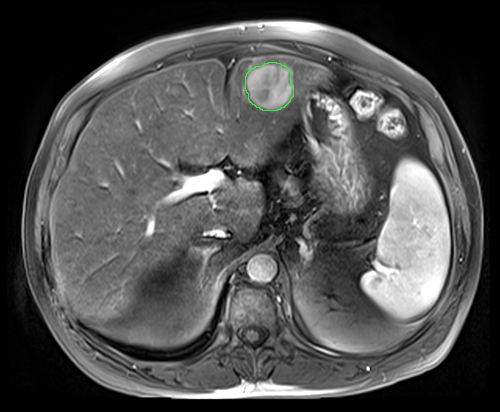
Hepatic MRI, axial image.
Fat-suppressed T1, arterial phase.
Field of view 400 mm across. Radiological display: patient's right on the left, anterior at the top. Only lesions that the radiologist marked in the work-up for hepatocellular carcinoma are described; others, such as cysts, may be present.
This image shows a 42 mm lesion in segment 3. It shows arterial phase hyperenhancement.
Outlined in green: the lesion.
On the whole exam it was read as LI-RADS LR-5. Diagnosed as hepatocellular carcinoma on imaging.